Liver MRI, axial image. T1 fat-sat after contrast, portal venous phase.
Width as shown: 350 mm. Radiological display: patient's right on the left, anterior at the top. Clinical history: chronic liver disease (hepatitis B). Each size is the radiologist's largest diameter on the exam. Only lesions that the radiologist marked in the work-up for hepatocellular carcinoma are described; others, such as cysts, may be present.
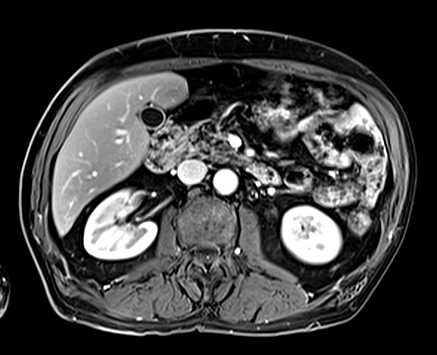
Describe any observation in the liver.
This patient had no HCC.
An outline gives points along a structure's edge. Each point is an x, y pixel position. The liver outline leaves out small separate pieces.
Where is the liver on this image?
The outline of the liver runs through 159,75 176,75 184,80 183,99 172,105 160,105 153,101 147,101 138,108 135,117 141,124 146,137 144,153 138,163 132,171 92,196 74,215 65,231 61,233 54,218 53,194 56,182 57,164 62,149 69,139 69,135 86,111 111,87 129,81 139,80 146,77 156,77.